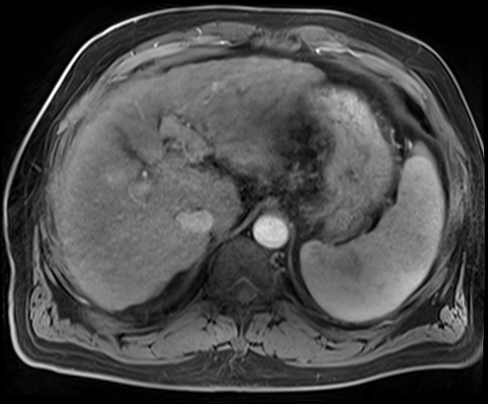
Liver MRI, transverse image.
Fat-suppressed T1, arterial phase.
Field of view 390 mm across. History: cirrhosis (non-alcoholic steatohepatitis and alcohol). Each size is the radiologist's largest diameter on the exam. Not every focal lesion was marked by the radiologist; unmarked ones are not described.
- Findings: This image shows a 1.8 cm nodule in segment 5. It is hyperintense in the arterial phase. This slice passes off its center.
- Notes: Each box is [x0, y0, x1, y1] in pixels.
- Position: Bounding box of the nodule: [107, 168, 123, 181].
- Impression: On the whole exam it was read as LR-3, intermediate probability of malignancy. Biopsy showed well differentiated hepatocellular carcinoma.